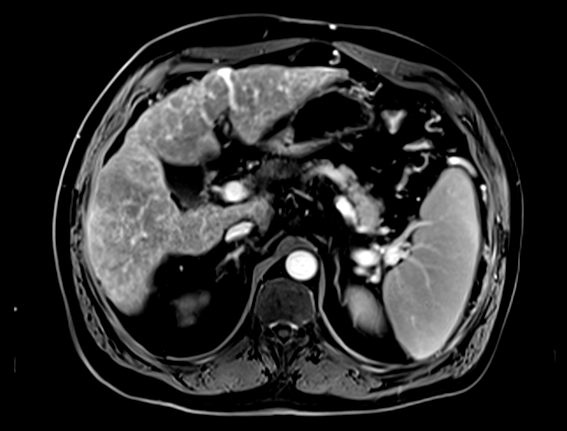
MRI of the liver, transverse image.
T1 fat-sat after contrast, delayed phase.
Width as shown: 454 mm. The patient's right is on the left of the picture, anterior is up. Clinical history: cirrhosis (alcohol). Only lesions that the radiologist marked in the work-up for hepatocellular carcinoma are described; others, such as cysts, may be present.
Description: There is a 4.8 cm lesion in segment V. It is about isointense to the liver in the delayed phase and is bordered by an enhancing capsule. This slice passes off its center. The radiologist also recorded washout in the delayed phase, which is at most subtle on this image.
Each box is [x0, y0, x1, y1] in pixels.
Bounding box of the lesion: [126, 147, 160, 185].
Conclusion: Reading of the full exam: LR-5 (definitely HCC). Tissue diagnosis: well differentiated HCC.